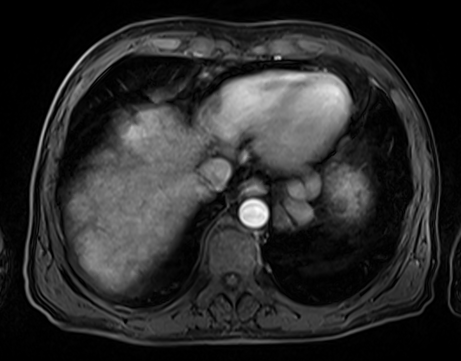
Hepatic MRI, axial slice.
Arterial phase T1 with fat suppression.
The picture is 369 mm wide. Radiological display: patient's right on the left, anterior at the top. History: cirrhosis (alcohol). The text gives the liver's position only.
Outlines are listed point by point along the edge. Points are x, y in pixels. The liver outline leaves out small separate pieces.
The liver's border passes through 160,108 169,109 176,114 189,132 203,136 207,142 199,156 188,167 189,173 202,186 204,191 182,211 169,235 157,246 146,264 136,272 125,285 105,285 90,271 80,253 78,243 88,232 88,228 86,226 76,227 76,222 71,211 72,201 76,195 82,193 86,189 88,177 99,173 105,167 97,161 98,159 104,154 111,154 118,150 121,142 121,132 124,126 140,114.